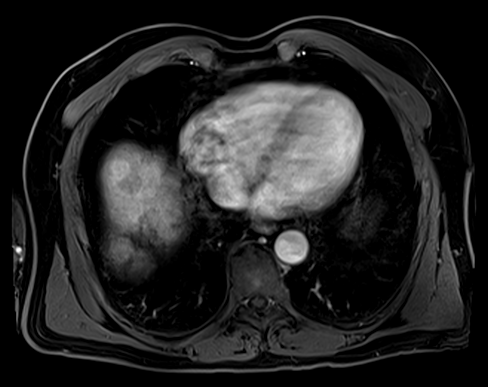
Liver MRI, axial slice.
Fat-suppressed T1, portal venous phase.
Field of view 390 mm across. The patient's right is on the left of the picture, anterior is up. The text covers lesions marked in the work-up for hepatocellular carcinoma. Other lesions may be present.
Reading: A 70 mm segment 8 lesion is seen. It is about isointense to the liver in the portal venous phase. This slice passes off its center. An enhancing capsule in the portal venous phase was recorded for this lesion. Washout in the portal venous phase was recorded for this lesion and is subtle at most on this image.
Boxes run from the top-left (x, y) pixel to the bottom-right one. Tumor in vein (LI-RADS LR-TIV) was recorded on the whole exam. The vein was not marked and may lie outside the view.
Position of the lesion: (108, 151) to (156, 195).
Summary: Recorded as hepatocellular carcinoma.